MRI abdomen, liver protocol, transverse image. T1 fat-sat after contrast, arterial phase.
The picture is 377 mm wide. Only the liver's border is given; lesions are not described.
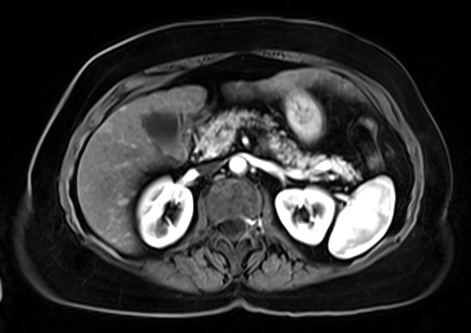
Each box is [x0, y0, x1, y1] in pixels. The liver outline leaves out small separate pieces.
The liver lies within [80, 87, 206, 252]. Another part of it: [223, 72, 361, 100].